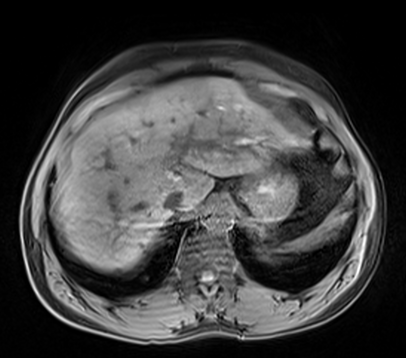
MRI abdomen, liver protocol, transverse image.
Fat-suppressed T1 before contrast.
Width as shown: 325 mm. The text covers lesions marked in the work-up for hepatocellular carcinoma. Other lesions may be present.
No hepatocellular carcinoma was diagnosed in this patient. Background: cirrhosis.